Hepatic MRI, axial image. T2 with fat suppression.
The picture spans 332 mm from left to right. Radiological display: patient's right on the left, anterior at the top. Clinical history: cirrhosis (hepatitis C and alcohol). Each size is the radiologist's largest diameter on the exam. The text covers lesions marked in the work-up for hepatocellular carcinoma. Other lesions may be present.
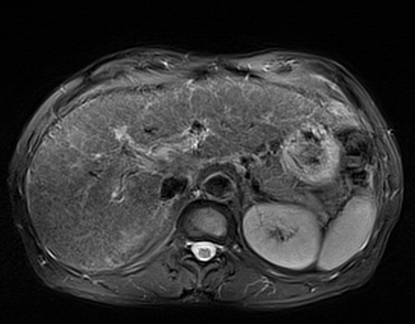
FINDINGS: 2.2 cm segment 5 nodule. It is slightly brighter than the liver on T2.
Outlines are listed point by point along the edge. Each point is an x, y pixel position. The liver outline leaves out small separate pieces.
Conclusion: On the whole exam it was read as LR-5, definitely HCC. Biopsy: poorly differentiated hepatocellular carcinoma.
The outline of the liver runs through (203, 83) (254, 83) (281, 89) (299, 95) (323, 109) (331, 120) (326, 122) (304, 116) (272, 139) (246, 151) (222, 157) (205, 157) (199, 154) (199, 146) (208, 132) (208, 124) (203, 119) (195, 120) (187, 128) (163, 140) (139, 139) (127, 126) (120, 126) (116, 129) (116, 137) (133, 172) (155, 175) (182, 155) (198, 158) (195, 172) (190, 175) (167, 174) (160, 179) (157, 199) (162, 204) (169, 204) (169, 210) (148, 242) (131, 256) (113, 264) (95, 264) (73, 261) (53, 250) (42, 236) (31, 204) (31, 171) (34, 160) (53, 128) (82, 106) (109, 95) (122, 92) (168, 92).